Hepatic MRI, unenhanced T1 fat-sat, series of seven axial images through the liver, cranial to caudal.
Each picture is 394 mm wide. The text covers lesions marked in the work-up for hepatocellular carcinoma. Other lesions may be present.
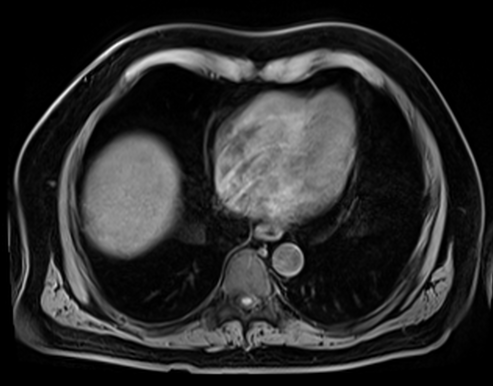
1.
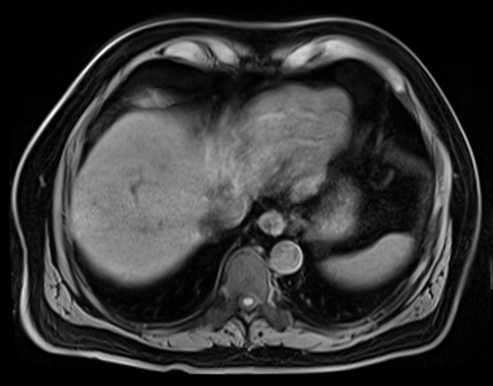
2.
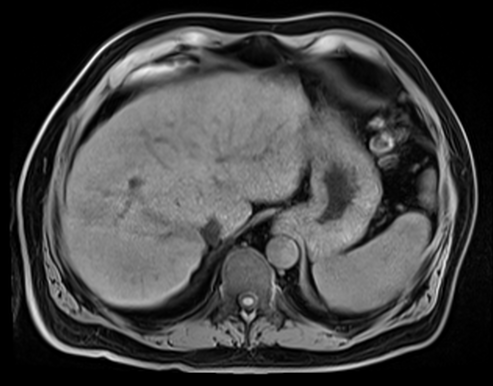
3.
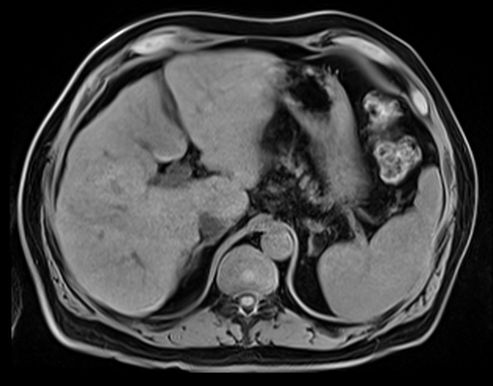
4.
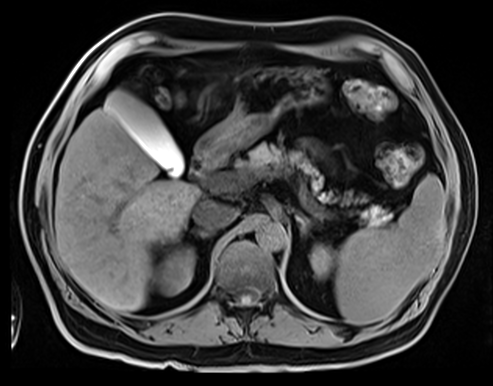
5.
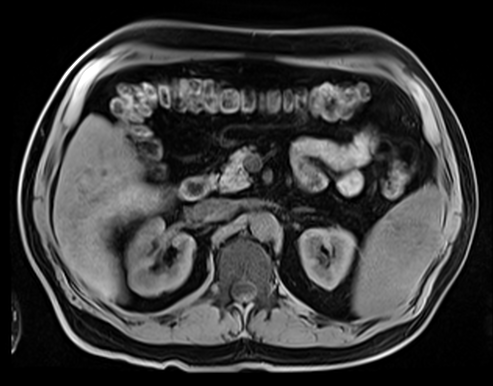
6.
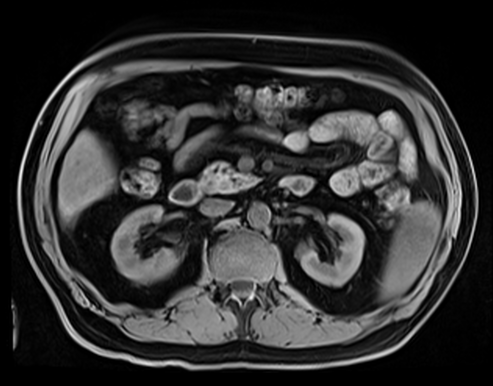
7.
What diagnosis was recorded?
No hepatocellular carcinoma was diagnosed in this patient. Background: cirrhosis.